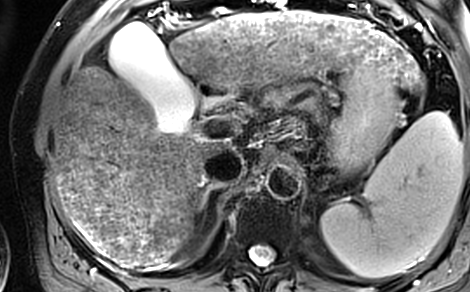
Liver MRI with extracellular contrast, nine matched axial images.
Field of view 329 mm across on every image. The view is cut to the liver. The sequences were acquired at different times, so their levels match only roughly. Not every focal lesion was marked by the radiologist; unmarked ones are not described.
1. T2 fat-sat.
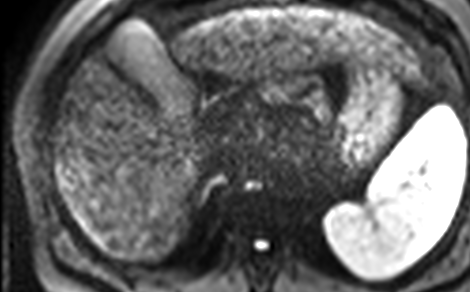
2. DWI at high b-value, b800.
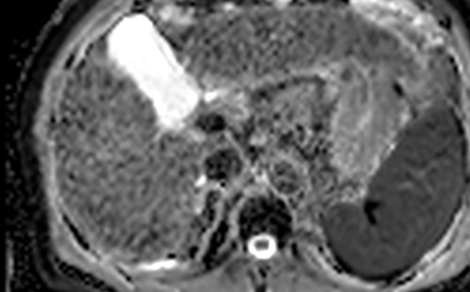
3. Apparent diffusion coefficient map.
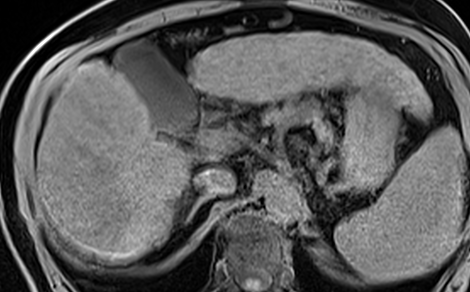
4. Fat-suppressed T1 before contrast.
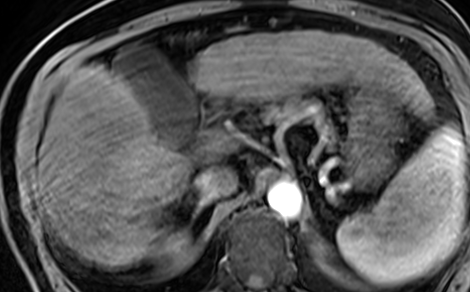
5. First of three arterial acquisitions.
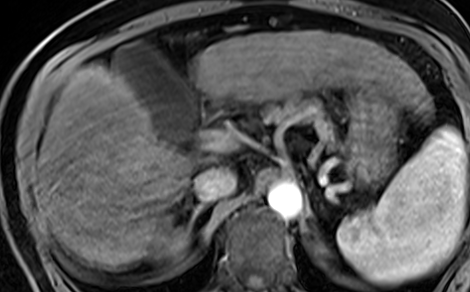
6. Arterial phase, second of three in one breath-hold.
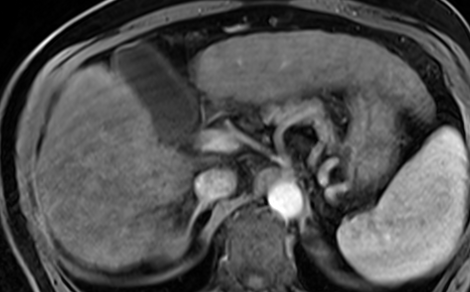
7. Arterial phase, third of three in one breath-hold.
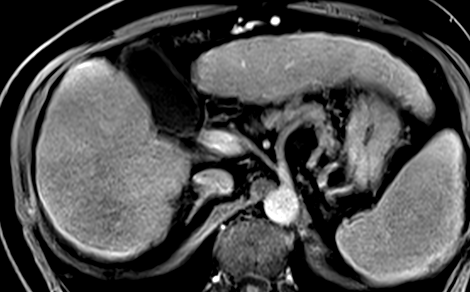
8. T1 fat-sat after contrast, portal venous phase.
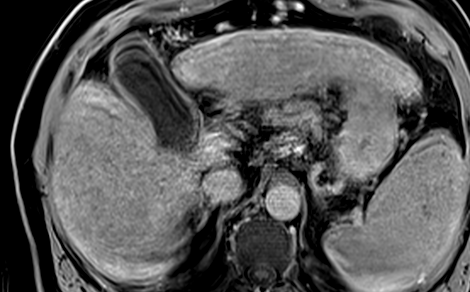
9. Fat-suppressed T1, delayed phase.
No hepatocellular carcinoma was diagnosed in this patient. Known cirrhosis.